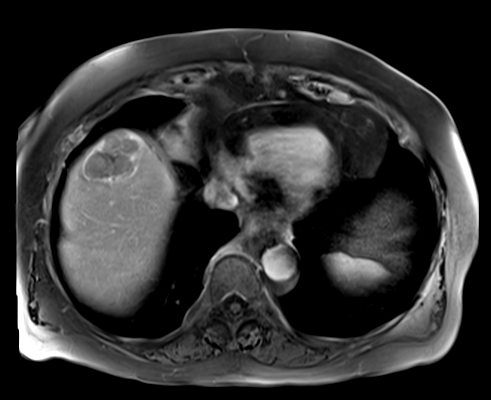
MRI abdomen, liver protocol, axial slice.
Fat-suppressed T1, delayed phase.
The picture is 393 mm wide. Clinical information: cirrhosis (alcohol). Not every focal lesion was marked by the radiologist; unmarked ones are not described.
Description: There is a 5.7 cm lesion in segment 8. It is darker than the liver in the delayed phase (washout) and is bordered by an enhancing capsule.
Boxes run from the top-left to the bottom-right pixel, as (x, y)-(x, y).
Position of the lesion: (83, 132)-(143, 181).
Summary: With all sequences, the radiologist's category is LR-5 (definitely HCC). Diagnosed as hepatocellular carcinoma on imaging.